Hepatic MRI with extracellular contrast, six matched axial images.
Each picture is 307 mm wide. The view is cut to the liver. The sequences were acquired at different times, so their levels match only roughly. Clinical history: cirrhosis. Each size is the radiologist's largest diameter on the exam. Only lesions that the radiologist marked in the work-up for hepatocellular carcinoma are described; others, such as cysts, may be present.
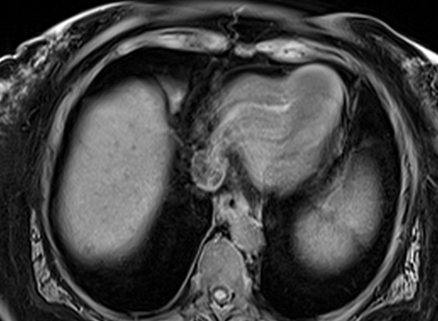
Image 1 of 6: Unenhanced T1 fat-sat. A 1.2 cm lesion in segment 7 has low signal on pre-contrast T1.
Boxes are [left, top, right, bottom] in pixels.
Position of the lesion: [82, 242, 95, 256].
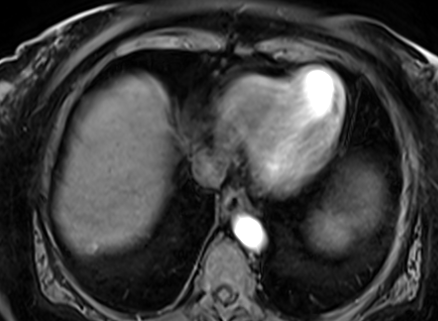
Image 2 of 6: First of three arterial acquisitions.
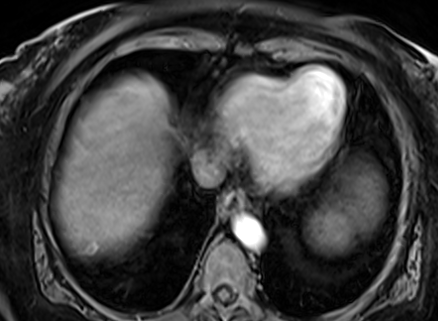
Image 3 of 6: Second of three arterial acquisitions.
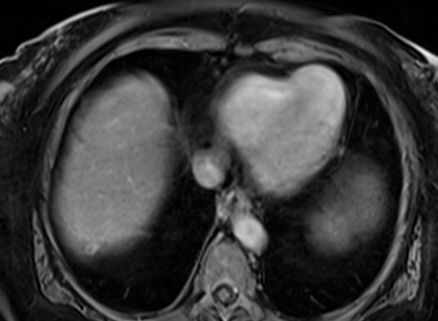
Image 4 of 6: Third of three arterial acquisitions. The lesion is darker than the liver in the arterial phase. The lesion lies within [86, 244, 95, 253].
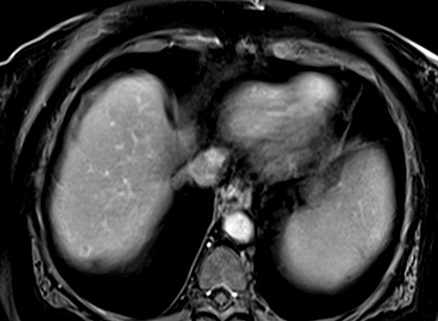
Image 5 of 6: Portal venous phase T1 with fat suppression. The lesion has nearly the same signal as the liver in the portal venous phase and is bordered by an enhancing capsule. Position of the lesion: [81, 245, 90, 255].
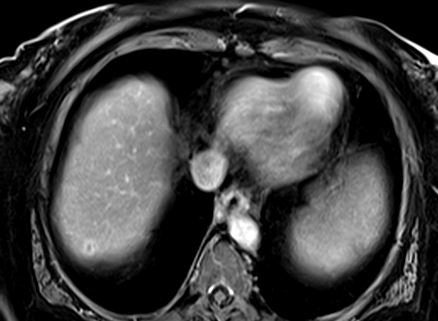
Image 6 of 6: T1 fat-sat after contrast, delayed phase. The lesion shows no washout in the delayed phase and is bordered by an enhancing capsule. The lesion lies within [84, 240, 93, 254].
{"findings": "The radiologist also recorded arterial phase hyperenhancement, which is hard to see on these images.", "impression": "1.2 cm segment 7 lesion. LR-4, probably HCC. The radiologist's working diagnosis was a dysplastic nodule."}